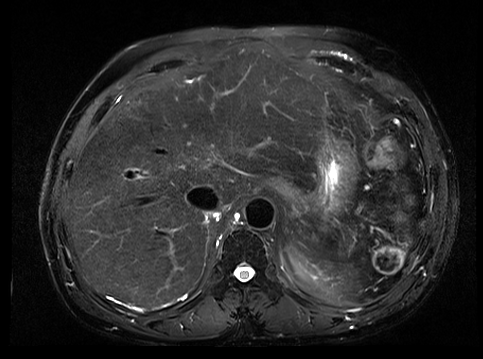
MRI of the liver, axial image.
T2 with fat suppression.
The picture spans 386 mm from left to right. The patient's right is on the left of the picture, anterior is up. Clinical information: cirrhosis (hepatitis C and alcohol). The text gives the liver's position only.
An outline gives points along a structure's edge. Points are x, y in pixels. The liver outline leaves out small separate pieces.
Liver outline: (256, 57) (270, 58) (292, 76) (313, 85) (320, 92) (320, 103) (317, 113) (318, 144) (309, 156) (313, 168) (311, 182) (305, 186) (297, 179) (281, 171) (259, 171) (236, 189) (228, 199) (224, 199) (207, 181) (195, 182) (184, 191) (181, 201) (185, 206) (200, 211) (203, 214) (205, 222) (205, 245) (201, 265) (198, 269) (198, 274) (194, 282) (180, 292) (151, 303) (108, 292) (93, 285) (89, 281) (83, 268) (73, 234) (73, 201) (78, 185) (78, 172) (83, 158) (90, 147) (109, 125) (120, 106) (140, 87) (163, 80) (177, 79) (191, 73) (211, 72) (222, 68) (232, 61).